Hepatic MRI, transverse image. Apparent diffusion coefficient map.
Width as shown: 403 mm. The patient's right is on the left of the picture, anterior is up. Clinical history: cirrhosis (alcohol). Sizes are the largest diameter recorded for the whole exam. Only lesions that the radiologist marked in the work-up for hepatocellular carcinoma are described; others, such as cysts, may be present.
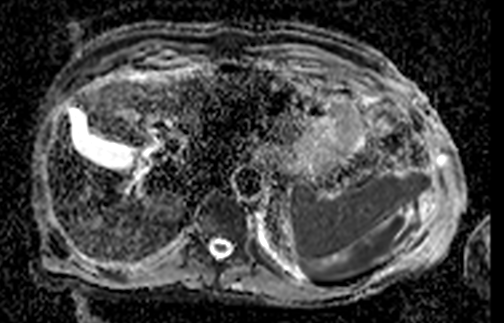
Findings: A lesion of 3.5 cm in segment 7 is seen. It has a higher ADC than the liver. It is cut away from its widest part here.
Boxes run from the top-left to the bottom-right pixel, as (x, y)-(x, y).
Position of the lesion: (157, 193)-(183, 222).